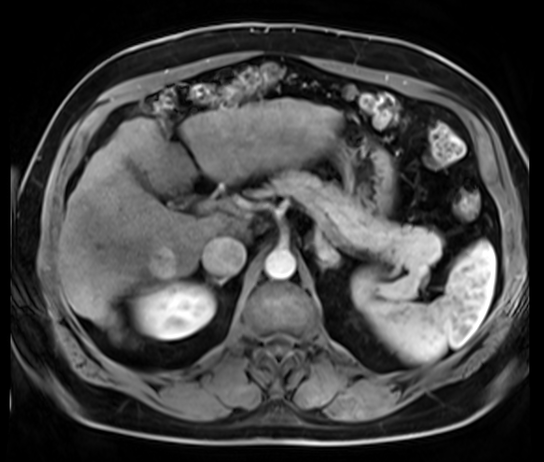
MRI of the liver, axial image.
Fat-suppressed T1, arterial phase.
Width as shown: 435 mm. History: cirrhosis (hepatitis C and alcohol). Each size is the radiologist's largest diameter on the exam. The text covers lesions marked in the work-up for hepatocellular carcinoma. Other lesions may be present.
Description: 32 mm segment VI lesion. It enhances more than the liver in the arterial phase.
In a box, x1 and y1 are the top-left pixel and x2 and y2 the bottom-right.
Bounding box of the lesion: x1=150 y1=246 x2=176 y2=277.
IMPRESSION: With all sequences, the radiologist's category is LI-RADS category LR-5 (definitely HCC). HCC by imaging criteria.